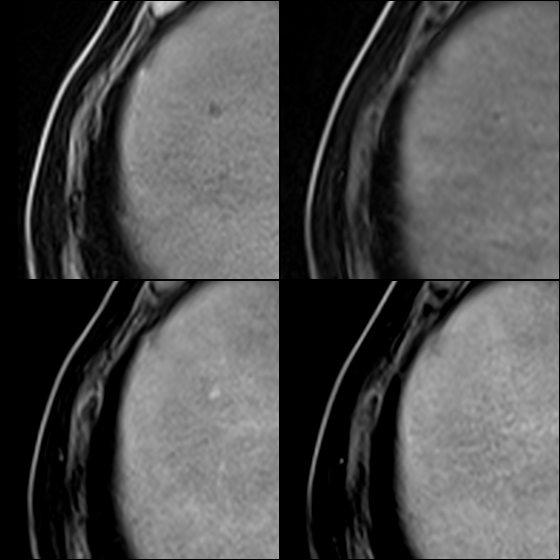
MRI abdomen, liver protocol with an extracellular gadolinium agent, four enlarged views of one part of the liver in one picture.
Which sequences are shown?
Tiles from left to right. Upper row: pre-contrast T1; arterial phase. Lower row: portal venous phase; delayed phase.
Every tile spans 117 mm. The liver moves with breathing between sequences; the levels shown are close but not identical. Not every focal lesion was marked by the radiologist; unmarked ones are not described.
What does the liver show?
No hepatocellular carcinoma was diagnosed in this patient. Known cirrhosis.